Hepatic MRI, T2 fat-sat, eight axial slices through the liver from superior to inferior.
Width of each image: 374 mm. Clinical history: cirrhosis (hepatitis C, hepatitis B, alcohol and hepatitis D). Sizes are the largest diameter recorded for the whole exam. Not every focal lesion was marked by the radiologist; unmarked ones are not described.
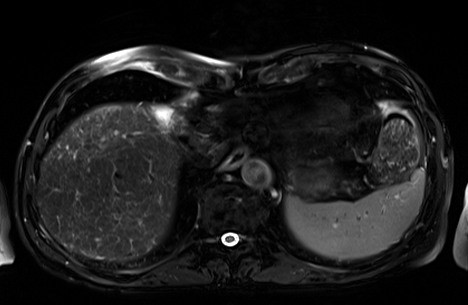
(1/8)
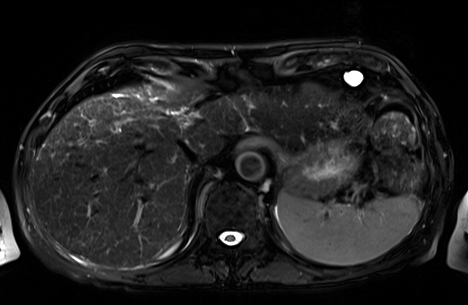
(2/8)
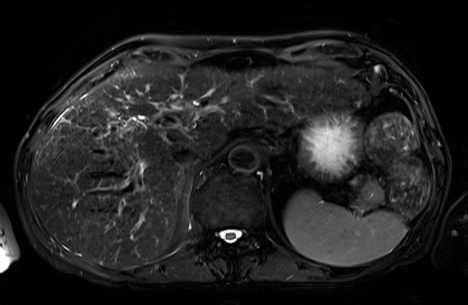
(3/8)
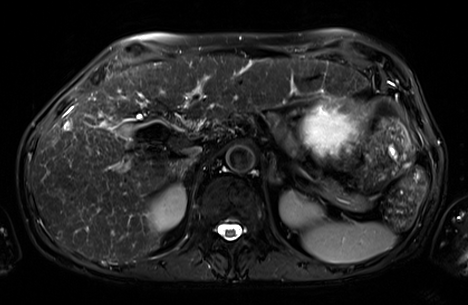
(4/8)
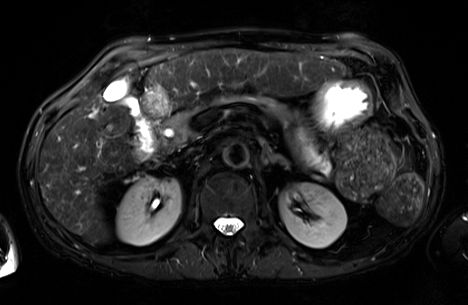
(5/8) A 26 mm segment 3 lesion has high signal on T2.
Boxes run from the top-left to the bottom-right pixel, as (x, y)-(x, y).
Bounding box of the 26 mm lesion in segment 3: (140, 84)-(172, 116).
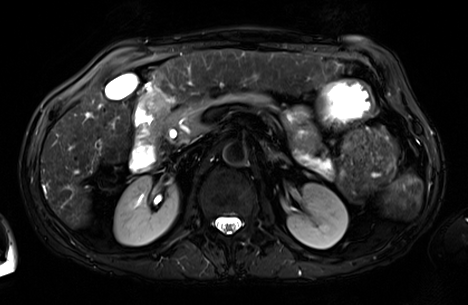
(6/8) The 26 mm lesion in segment 3 is seen again. Bounding box of the 26 mm lesion in segment 3: (142, 90)-(169, 115). A 12 mm lesion in segment 3 has high signal on T2. Bounding box of the 12 mm lesion in segment 3: (152, 72)-(163, 85).
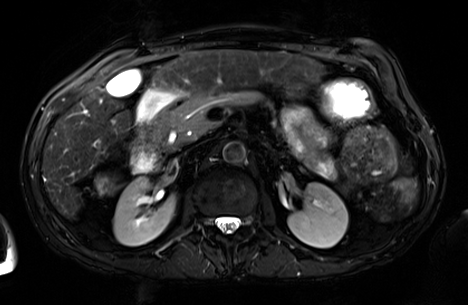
(7/8)
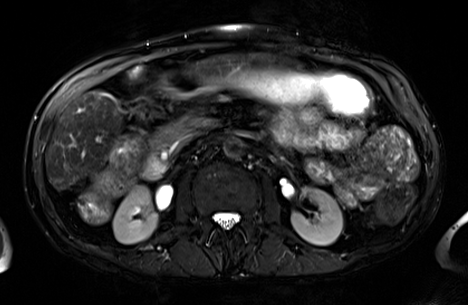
(8/8)
- Impression: Two lesions marked on this exam: 26 mm lesion in segment 3, LR-5, biopsy-proven HCC; lesion of 12 mm in segment 3, LR-4, presumed dysplastic nodule. Recorded pattern: single tumor; Barcelona criteria: early stage. The radiologist recorded extensive cirrhotic distortion and a nodular contour.